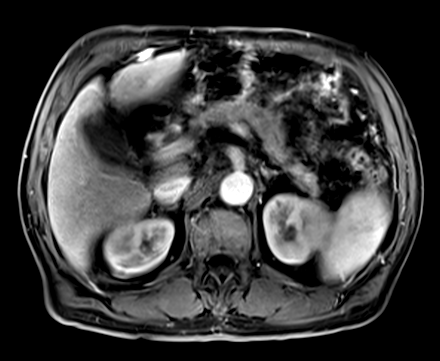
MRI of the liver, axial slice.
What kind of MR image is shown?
T1 fat-sat after contrast, portal venous phase.
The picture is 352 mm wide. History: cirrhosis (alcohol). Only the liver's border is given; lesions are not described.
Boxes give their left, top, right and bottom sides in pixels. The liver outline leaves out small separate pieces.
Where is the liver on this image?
Bounding box of the liver: left=49, top=44, right=206, bottom=267.